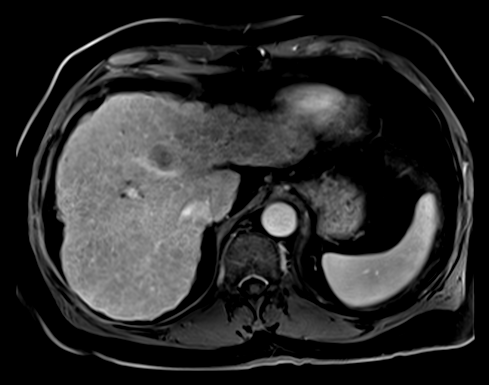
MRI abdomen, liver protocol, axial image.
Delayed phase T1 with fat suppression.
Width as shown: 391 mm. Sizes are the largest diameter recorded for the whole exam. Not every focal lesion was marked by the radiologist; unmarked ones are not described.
Description: This image shows an observation of 3.1 cm in segment 4. It shows washout in the delayed phase. An enhancing capsule in the delayed phase was recorded for this lesion.
Conclusion: Reading of the full exam: LR-5 (definitely HCC). Diagnosed as hepatocellular carcinoma on imaging.